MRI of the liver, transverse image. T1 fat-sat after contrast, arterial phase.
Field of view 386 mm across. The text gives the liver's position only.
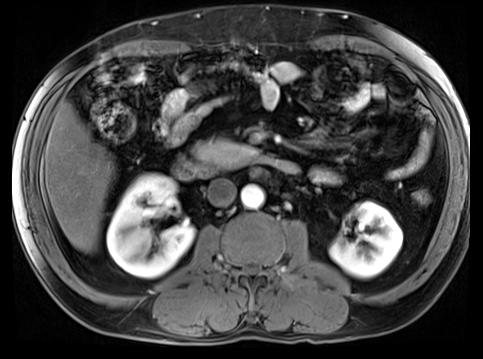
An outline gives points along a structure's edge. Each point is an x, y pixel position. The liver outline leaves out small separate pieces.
The outline of the liver runs through 65,106 70,106 72,109 73,114 82,128 85,139 97,147 104,154 110,164 108,181 98,212 96,242 94,247 89,248 80,245 68,234 52,201 48,184 48,160 52,133.